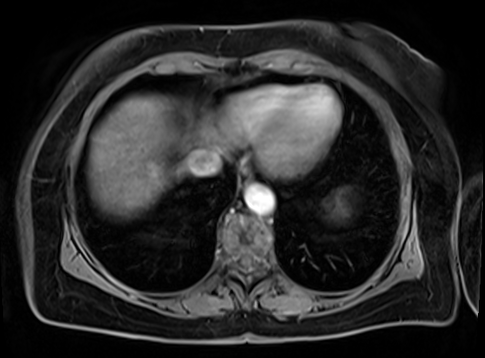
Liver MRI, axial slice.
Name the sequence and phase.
Arterial phase T1 with fat suppression.
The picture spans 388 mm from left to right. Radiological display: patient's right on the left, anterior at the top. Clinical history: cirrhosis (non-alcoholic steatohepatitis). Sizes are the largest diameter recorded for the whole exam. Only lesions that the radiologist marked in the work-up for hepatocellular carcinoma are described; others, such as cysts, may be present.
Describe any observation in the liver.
There is a 13 mm nodule in segment 8. It shows arterial phase hyperenhancement.
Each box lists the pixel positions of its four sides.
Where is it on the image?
The nodule lies within left=148, top=164, right=157, bottom=176.
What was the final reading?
With all sequences, the radiologist's category is LI-RADS LR-3. Recorded as a presumed dysplastic nodule; not diagnosed as HCC.